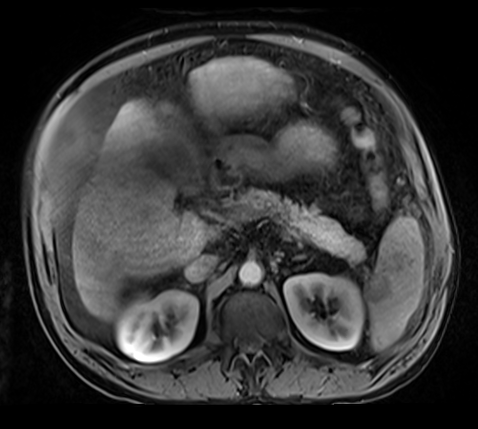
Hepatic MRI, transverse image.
Fat-suppressed T1, arterial phase.
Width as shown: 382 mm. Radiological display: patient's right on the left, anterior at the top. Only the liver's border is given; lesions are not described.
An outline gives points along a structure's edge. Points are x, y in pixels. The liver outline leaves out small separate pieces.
The liver's border passes through 129,105 140,106 145,109 156,124 155,138 146,142 142,146 139,156 144,170 170,189 171,194 168,205 169,214 179,219 183,216 191,216 201,226 204,237 202,243 196,250 184,260 165,267 155,273 136,273 125,275 117,287 110,312 103,313 92,309 81,291 75,263 76,237 82,211 87,200 87,195 100,166 100,160 106,149 108,138 119,115. Another part of it: 231,58 254,60 280,73 283,77 280,90 265,103 251,109 214,111 207,108 197,97 194,74 218,61.